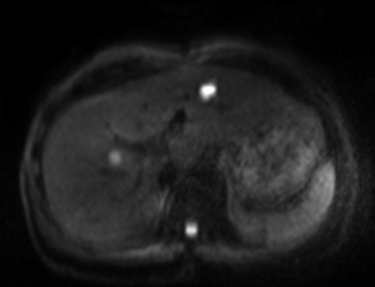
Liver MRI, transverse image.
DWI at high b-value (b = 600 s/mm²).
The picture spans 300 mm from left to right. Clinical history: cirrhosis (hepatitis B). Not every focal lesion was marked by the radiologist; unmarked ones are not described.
FINDINGS: Nodule of 14 mm in segment 5. It is much brighter than the liver on high b-value diffusion. A nodule of 18 mm in segment 2 is seen. It is markedly hyperintense on high b-value diffusion.
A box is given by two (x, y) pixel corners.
The nodule in segment 5 lies within (110, 150)-(119, 163). Position of the nodule in segment 2: (197, 82)-(216, 101).
Impression: Whole exam. The nodule in segment 5: LR-5, HCC by imaging. The nodule in segment 2: LR-5, HCC by imaging.